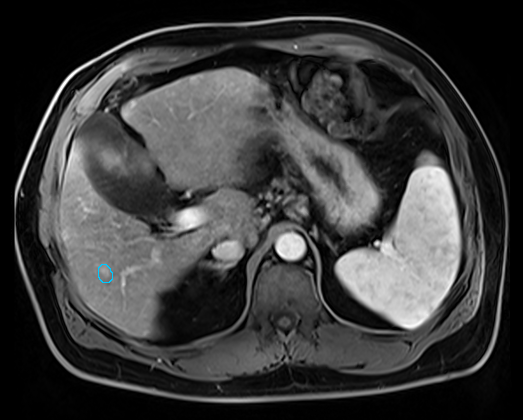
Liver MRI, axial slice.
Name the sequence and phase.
Fat-suppressed T1, arterial phase.
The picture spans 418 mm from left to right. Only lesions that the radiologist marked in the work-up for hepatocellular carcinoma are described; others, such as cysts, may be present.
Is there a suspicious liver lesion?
This image shows a 21 mm nodule in segment 6. It is brighter than the liver in the arterial phase. This slice passes off its center.
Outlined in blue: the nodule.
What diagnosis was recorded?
With all sequences, the radiologist's category is LI-RADS LR-3. The radiologist's working diagnosis was a dysplastic nodule.